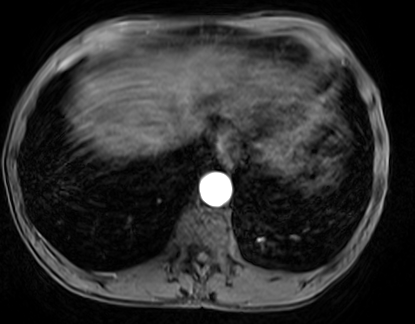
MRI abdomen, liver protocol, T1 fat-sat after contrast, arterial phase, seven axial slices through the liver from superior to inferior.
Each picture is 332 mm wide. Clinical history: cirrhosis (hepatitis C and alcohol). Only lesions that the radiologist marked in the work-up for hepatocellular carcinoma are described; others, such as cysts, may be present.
Image 1 of 7
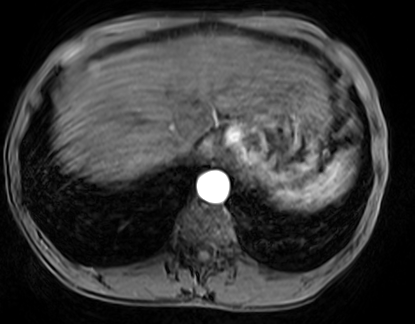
Image 2 of 7: A 17 mm segment VIII lesion enhances more than the liver in the arterial phase.
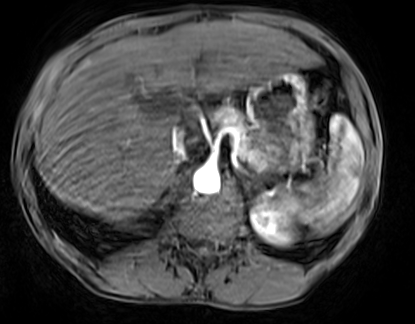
Image 3 of 7: An 11 mm lesion in segment V enhances more than the liver in the arterial phase.
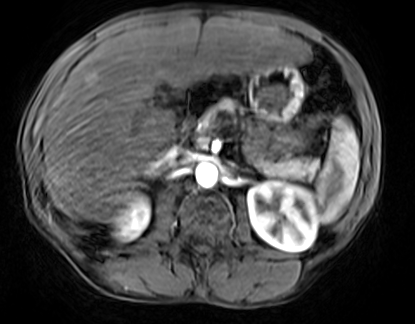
Image 4 of 7: A 22 mm lesion in segment V shows arterial phase hyperenhancement.
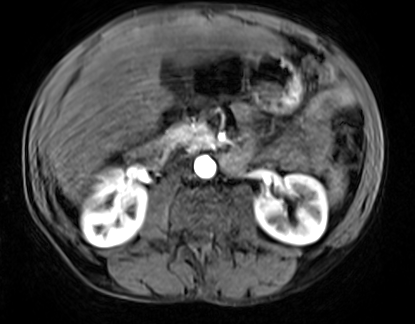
Image 5 of 7
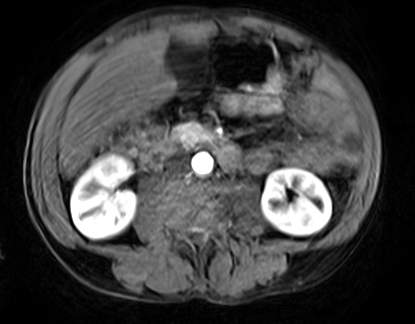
Image 6 of 7
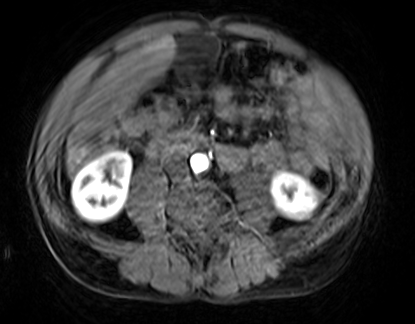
Image 7 of 7
Three lesions marked on this exam: lesion of 17 mm in segment VIII, LR-5, HCC by imaging; lesion of 11 mm in segment V, LR-5, HCC by imaging; 22 mm lesion in segment V, LR-5, biopsy-proven HCC. Multiple tumors, early stage by the Barcelona criteria. The radiologist recorded mild cirrhotic distortion.